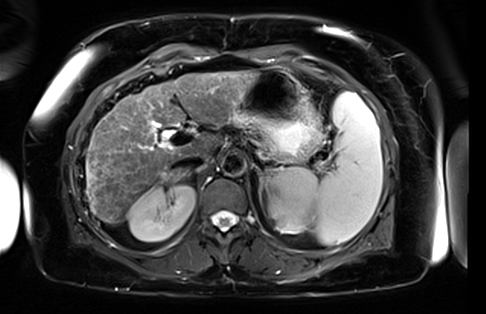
MRI abdomen, liver protocol, axial image.
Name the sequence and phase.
Fat-suppressed T2.
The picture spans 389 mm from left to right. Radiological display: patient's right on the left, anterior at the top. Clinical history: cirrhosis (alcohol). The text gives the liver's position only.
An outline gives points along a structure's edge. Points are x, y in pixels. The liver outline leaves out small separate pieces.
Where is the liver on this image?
Liver outline: (239, 73) (258, 74) (250, 87) (222, 118) (205, 121) (194, 117) (187, 110) (181, 97) (172, 92) (166, 102) (182, 113) (183, 117) (178, 124) (165, 124) (163, 122) (157, 124) (150, 140) (152, 148) (164, 145) (170, 148) (185, 148) (199, 137) (210, 135) (216, 142) (206, 152) (213, 157) (209, 165) (198, 171) (198, 167) (205, 163) (200, 153) (186, 154) (169, 160) (168, 166) (171, 169) (185, 167) (189, 170) (189, 175) (181, 180) (155, 179) (150, 182) (133, 199) (127, 210) (115, 220) (99, 217) (94, 212) (88, 198) (87, 188) (87, 170) (93, 155) (93, 137) (102, 123) (124, 100) (129, 96) (139, 94) (151, 85) (170, 84) (182, 80) (190, 74).